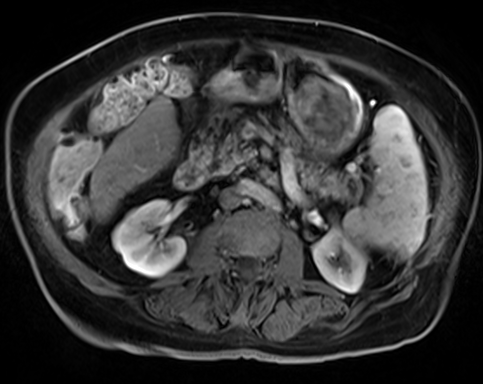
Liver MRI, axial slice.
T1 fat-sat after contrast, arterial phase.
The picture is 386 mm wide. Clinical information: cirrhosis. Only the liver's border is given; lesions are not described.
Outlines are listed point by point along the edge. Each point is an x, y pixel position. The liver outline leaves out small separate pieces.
The outline of the liver runs through (159, 98) (166, 100) (171, 108) (174, 138) (168, 155) (157, 168) (129, 188) (117, 200) (106, 218) (98, 218) (94, 214) (91, 204) (94, 175) (96, 171) (119, 138) (131, 129).